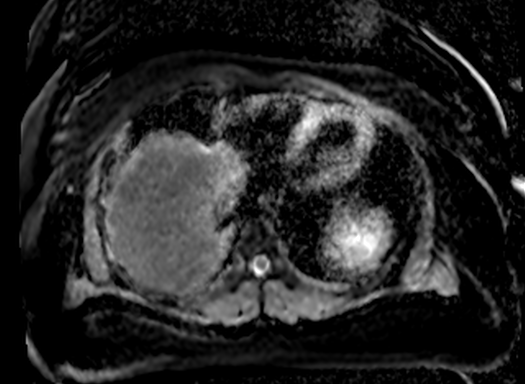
MRI of the liver, ADC map, seven axial slices through the liver from superior to inferior.
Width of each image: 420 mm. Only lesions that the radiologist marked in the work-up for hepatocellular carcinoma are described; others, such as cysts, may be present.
1.
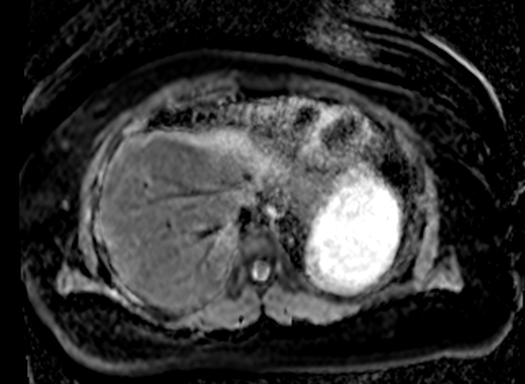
2.
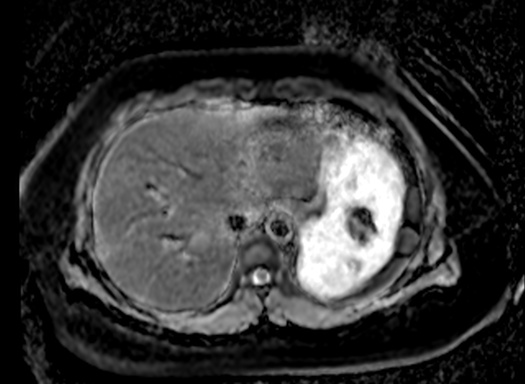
3. A 21 mm observation in segment VII can be seen on the ADC map.
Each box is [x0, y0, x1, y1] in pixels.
Bounding box of the observation in segment VII: [190, 233, 207, 252].
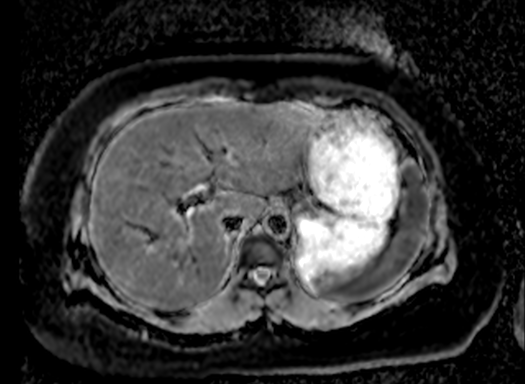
4.
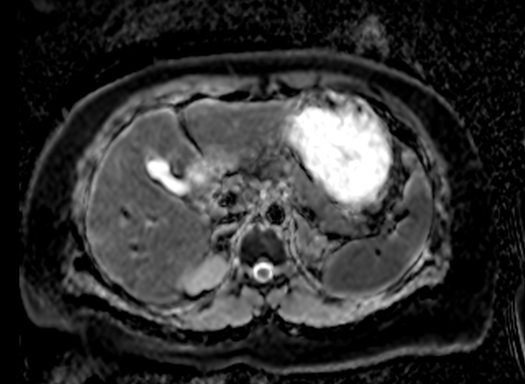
5.
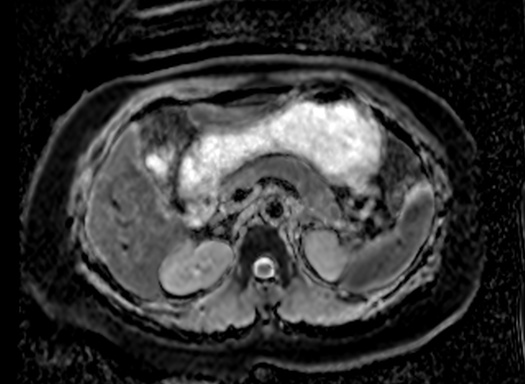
6.
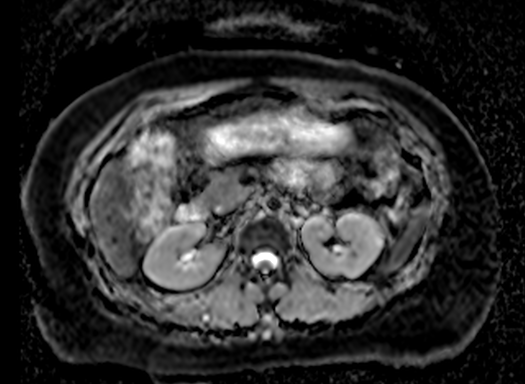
7.
The 14 mm segment V observation is not visible on the ADC map. Two lesions marked on this exam: 21 mm observation in segment VII, LR-5, biopsy-proven HCC; observation of 14 mm in segment V, LR-2, hemangioma. Single tumor, early stage by the Barcelona criteria. No cirrhosis was recorded. Background liver as recorded for the exam: no cirrhotic distortion.